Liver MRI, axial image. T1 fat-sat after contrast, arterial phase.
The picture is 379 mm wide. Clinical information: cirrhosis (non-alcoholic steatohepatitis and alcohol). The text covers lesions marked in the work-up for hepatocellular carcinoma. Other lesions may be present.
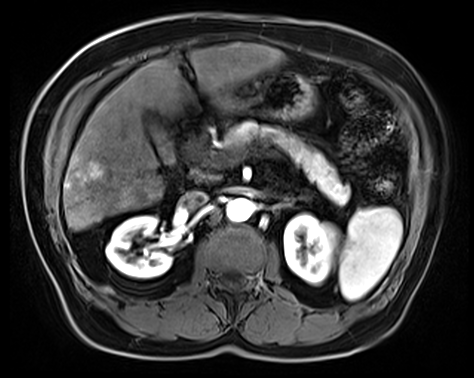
- Findings: 63 mm lesion in segments 5, 6, 7 and 8. It is hyperenhancing in the arterial phase. It is cut away from its widest part here.
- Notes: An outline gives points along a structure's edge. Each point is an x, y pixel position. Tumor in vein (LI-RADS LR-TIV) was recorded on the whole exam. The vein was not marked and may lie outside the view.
- Position: The outline of the lesion runs through 85,159 98,159 108,167 110,171 110,187 107,193 96,193 86,187 71,189 66,185 69,175.
- Impression: Biopsy: hepatocellular carcinoma.